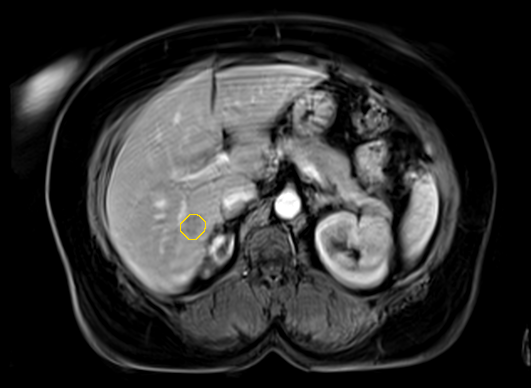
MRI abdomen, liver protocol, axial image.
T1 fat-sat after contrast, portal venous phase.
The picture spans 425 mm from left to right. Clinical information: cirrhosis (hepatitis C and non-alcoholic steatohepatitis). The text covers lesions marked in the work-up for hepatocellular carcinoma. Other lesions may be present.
Reading: A 30 mm mass in segment 7 is seen. It shows washout in the portal venous phase. It is cut away from its widest part here.
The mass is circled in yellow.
Conclusion: With all sequences, the radiologist's category is LR-5, definitely HCC. Tissue diagnosis: well differentiated HCC.